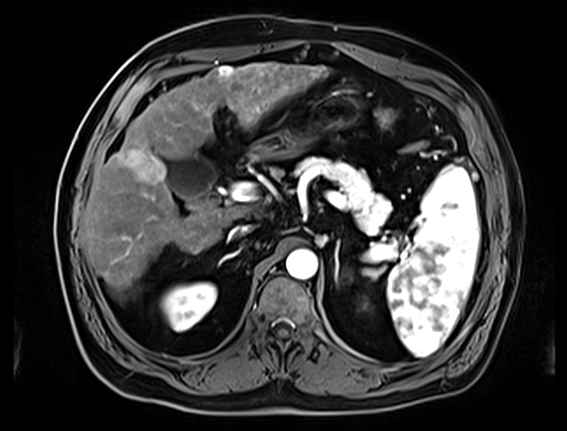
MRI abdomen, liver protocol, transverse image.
Arterial phase T1 with fat suppression.
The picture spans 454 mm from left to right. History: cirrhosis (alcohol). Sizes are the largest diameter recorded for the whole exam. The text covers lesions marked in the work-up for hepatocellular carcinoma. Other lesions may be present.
- Findings: 48 mm segment V mass. It enhances more than the liver in the arterial phase.
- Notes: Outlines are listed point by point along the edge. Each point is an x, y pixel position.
- Position: Outline of the mass: (130, 149) (141, 149) (146, 154) (162, 161) (166, 169) (164, 177) (156, 183) (140, 181) (118, 155) (120, 152) (127, 152).
- Impression: On the whole exam it was read as LI-RADS LR-5. Tissue diagnosis: well differentiated HCC.